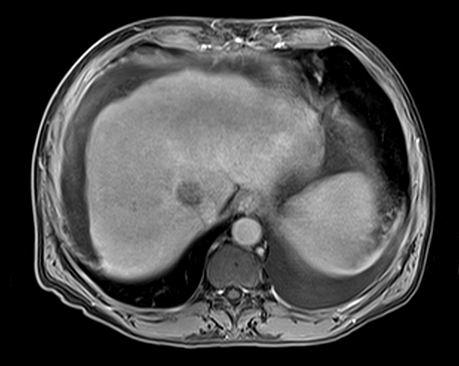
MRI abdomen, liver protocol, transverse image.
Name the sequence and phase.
Delayed phase T1 with fat suppression.
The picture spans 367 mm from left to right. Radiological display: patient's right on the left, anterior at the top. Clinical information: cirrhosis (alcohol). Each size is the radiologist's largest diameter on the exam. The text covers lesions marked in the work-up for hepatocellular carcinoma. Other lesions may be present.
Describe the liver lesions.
An observation of 28 mm in segment VIII is seen. It is darker than the liver in the delayed phase. An enhancing capsule in the delayed phase was recorded for this lesion.
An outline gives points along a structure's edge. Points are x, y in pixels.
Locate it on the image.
The outline of the observation runs through 185,181 195,182 200,185 203,191 202,202 197,205 182,205 176,199 176,187 180,182.
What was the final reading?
On the whole exam it was read as LR-5 (definitely HCC). Biopsy: hepatocellular carcinoma.